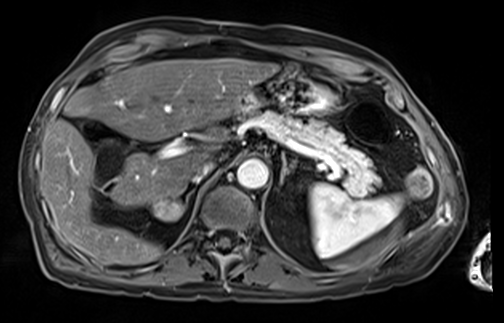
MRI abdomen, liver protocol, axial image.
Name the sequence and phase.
Fat-suppressed T1, arterial phase.
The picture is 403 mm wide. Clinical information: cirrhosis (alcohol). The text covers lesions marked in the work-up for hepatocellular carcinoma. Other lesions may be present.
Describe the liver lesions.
Lesion of 35 mm in segment 7. It is hyperenhancing in the arterial phase. This slice passes off its center.
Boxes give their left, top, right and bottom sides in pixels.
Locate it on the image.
The lesion lies within left=153, top=196, right=184, bottom=221.